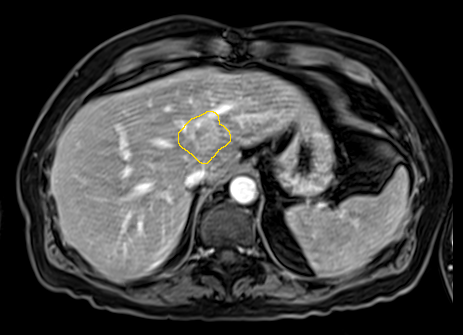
MRI of the liver, transverse image.
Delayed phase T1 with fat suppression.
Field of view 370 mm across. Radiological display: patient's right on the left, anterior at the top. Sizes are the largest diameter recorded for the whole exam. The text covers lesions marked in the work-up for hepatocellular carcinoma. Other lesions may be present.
- Findings: Observation in segments II and IV. It has nearly the same signal as the liver in the delayed phase. The radiologist also recorded an enhancing capsule in the delayed phase. Washout in the delayed phase was recorded for this lesion and is subtle at most on this image.
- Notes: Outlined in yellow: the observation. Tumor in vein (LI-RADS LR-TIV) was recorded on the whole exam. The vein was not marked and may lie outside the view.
- Impression: Biopsy showed well differentiated hepatocellular carcinoma.